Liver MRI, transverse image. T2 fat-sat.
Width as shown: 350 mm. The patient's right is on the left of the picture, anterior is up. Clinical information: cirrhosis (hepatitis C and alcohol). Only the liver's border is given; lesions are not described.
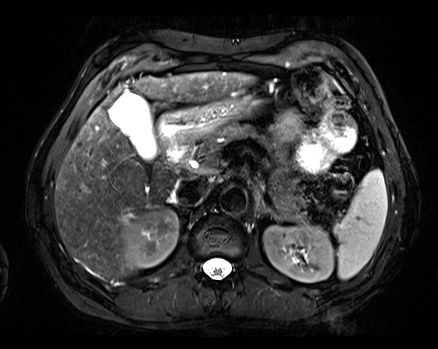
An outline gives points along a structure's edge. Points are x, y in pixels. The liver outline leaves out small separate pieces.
The outline of the liver runs through (119, 85) (122, 88) (115, 96) (107, 110) (107, 123) (118, 133) (139, 160) (142, 170) (142, 194) (146, 200) (141, 205) (132, 206) (125, 211) (120, 226) (119, 269) (112, 278) (107, 278) (81, 259) (75, 253) (65, 237) (60, 218) (60, 185) (66, 169) (66, 164) (80, 132) (94, 112) (110, 93) (119, 87). A separate part of the liver in this plane: (214, 73) (233, 73) (239, 76) (251, 76) (252, 80) (213, 97) (201, 100) (181, 100) (149, 95) (139, 89) (137, 85) (146, 78) (175, 80) (183, 77) (211, 75).